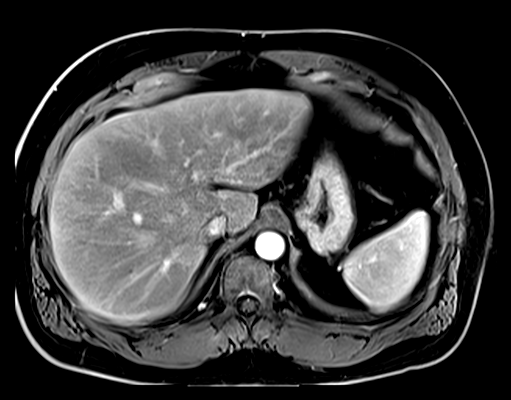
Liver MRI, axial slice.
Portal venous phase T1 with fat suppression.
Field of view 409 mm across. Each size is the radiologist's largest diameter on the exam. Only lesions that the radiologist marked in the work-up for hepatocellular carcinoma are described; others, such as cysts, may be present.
No HCC was found on this exam. Chronic liver disease without cirrhosis.
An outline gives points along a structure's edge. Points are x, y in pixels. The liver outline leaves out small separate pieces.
Liver outline: (247, 91) (275, 91) (285, 95) (298, 96) (308, 106) (308, 113) (287, 151) (281, 167) (275, 173) (256, 184) (235, 184) (223, 181) (214, 181) (211, 184) (214, 190) (253, 196) (256, 199) (256, 206) (250, 221) (236, 231) (229, 232) (229, 215) (226, 212) (221, 211) (207, 219) (201, 225) (198, 233) (206, 246) (201, 258) (178, 296) (159, 311) (140, 317) (120, 317) (100, 311) (79, 298) (74, 288) (65, 279) (60, 268) (55, 254) (51, 228) (54, 195) (68, 157) (77, 141) (106, 121) (134, 115) (176, 99) (207, 93) (245, 93).